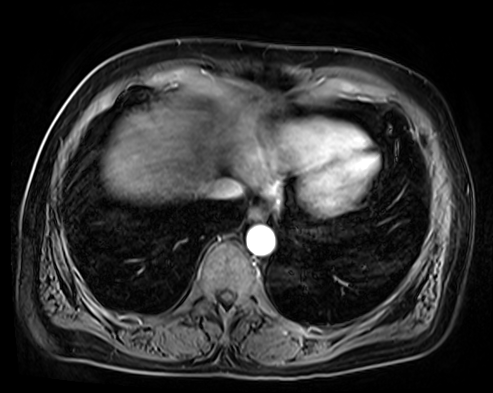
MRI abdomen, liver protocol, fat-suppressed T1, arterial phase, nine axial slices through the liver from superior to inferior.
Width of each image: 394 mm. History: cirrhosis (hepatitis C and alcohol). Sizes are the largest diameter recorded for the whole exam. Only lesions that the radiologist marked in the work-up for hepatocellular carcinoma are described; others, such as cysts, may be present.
Image 1 of 9
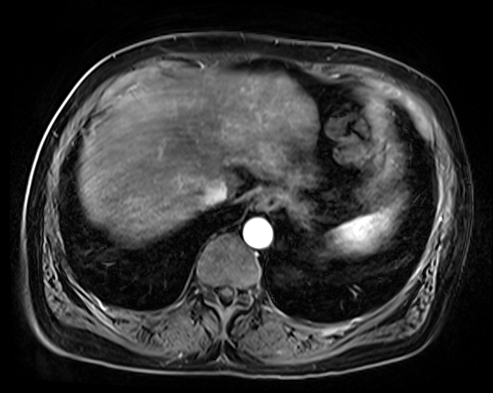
Image 2 of 9
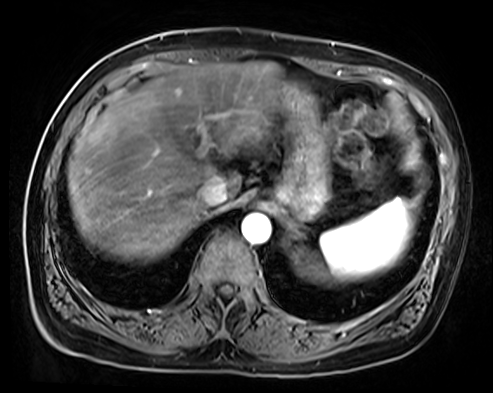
Image 3 of 9: A 35 mm lesion in segment 8 shows arterial phase hyperenhancement. A 9 mm lesion in segment 4 enhances more than the liver in the arterial phase.
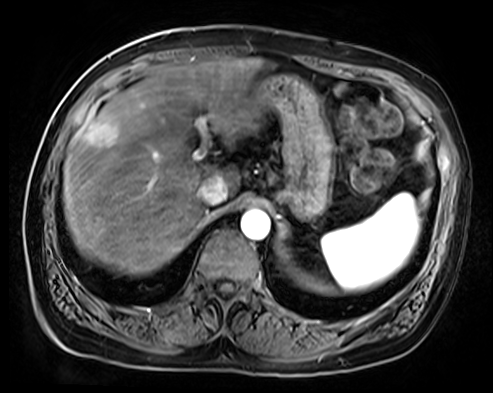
Image 4 of 9: The 35 mm lesion in segment 8 is seen again.
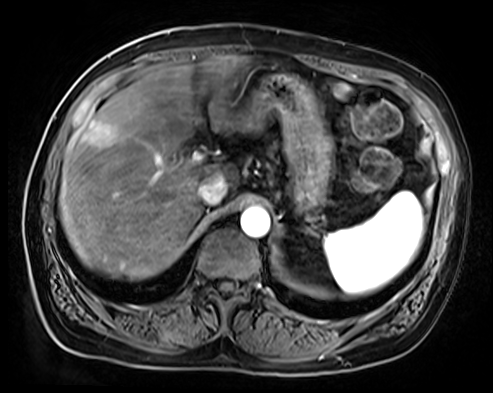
Image 5 of 9: The 35 mm lesion in segment 8 is seen again. A 9 mm segment 8 lesion enhances more than the liver in the arterial phase.
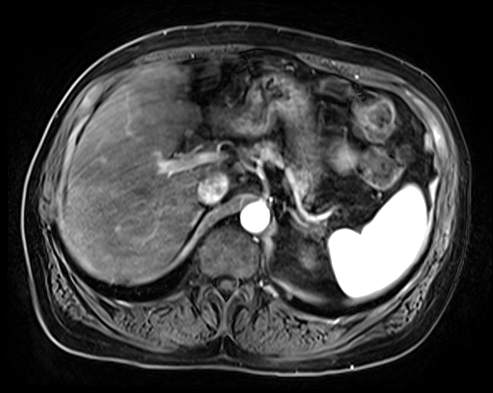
Image 6 of 9
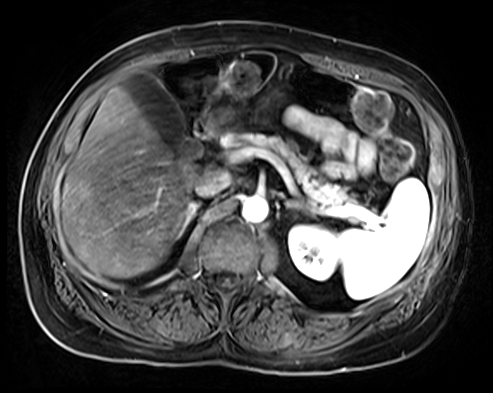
Image 7 of 9
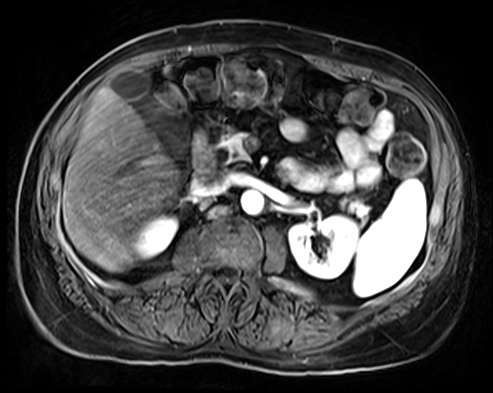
Image 8 of 9
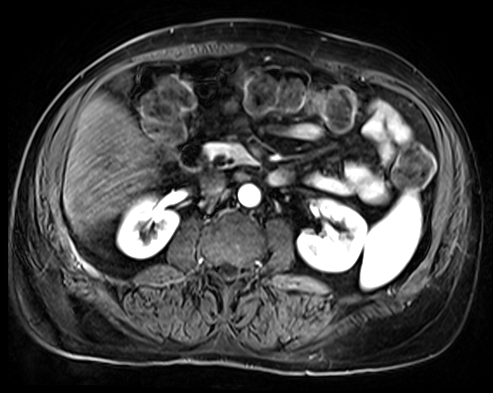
Image 9 of 9
Conclusion: Marked on the whole exam (three): 9 mm segment 4 lesion, LR-4, presumed dysplastic nodule; 35 mm segment 8 lesion, LR-5, biopsy-proven HCC; 9 mm lesion in segment 8, LR-4, presumed dysplastic nodule. Single tumor, early stage by the Barcelona criteria. Background liver as recorded for the exam: moderate cirrhotic distortion.